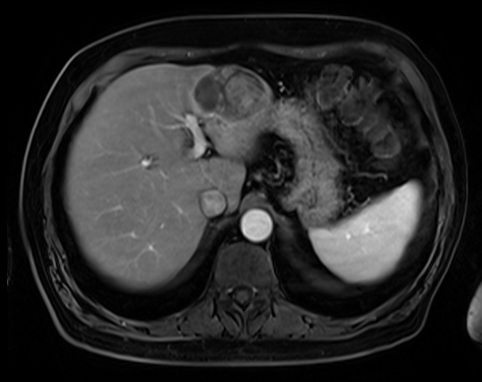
MRI of the liver, axial image.
T1 fat-sat after contrast, arterial phase.
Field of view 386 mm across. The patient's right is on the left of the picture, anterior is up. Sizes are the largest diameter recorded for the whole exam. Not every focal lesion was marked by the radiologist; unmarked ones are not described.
62 mm observation in segments II and III. It is darker than the liver in the arterial phase. The radiologist also recorded arterial phase hyperenhancement, which is hard to see on this image. On the whole exam it was read as LI-RADS category LR-5 (definitely HCC). Diagnosed as hepatocellular carcinoma on imaging.